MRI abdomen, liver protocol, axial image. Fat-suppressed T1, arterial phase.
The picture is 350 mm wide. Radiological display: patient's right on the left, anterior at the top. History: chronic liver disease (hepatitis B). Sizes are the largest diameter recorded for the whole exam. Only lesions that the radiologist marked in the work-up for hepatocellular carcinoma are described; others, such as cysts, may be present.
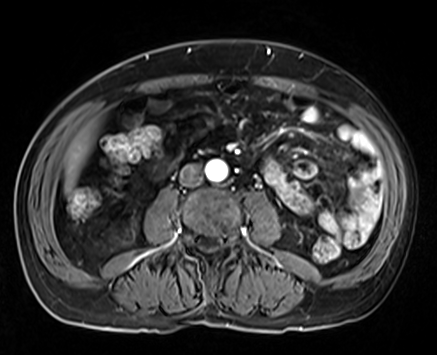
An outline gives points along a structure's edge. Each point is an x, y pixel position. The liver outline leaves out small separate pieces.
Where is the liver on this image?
Liver outline: (92, 127) (96, 128) (90, 148) (84, 155) (77, 169) (77, 174) (71, 190) (67, 192) (68, 155) (72, 147) (88, 129).